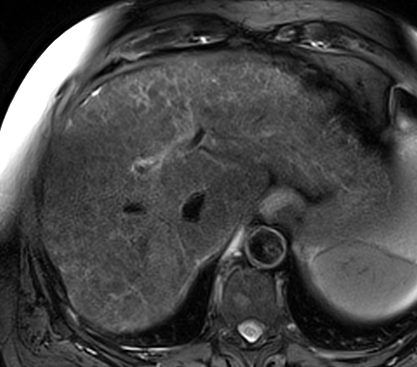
MRI abdomen, liver protocol with an extracellular gadolinium agent, seven matched axial images.
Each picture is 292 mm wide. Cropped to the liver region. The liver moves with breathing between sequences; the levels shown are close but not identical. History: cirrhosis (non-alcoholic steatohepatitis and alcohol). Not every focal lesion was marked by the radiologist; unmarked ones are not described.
(1/7) Fat-suppressed T2. A lesion of 28 mm in segment 7 is slightly brighter than the liver on T2.
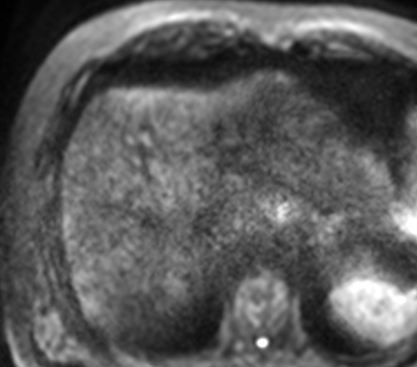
(2/7) DWI at high b-value, b800. The lesion is not visible on high b-value diffusion.
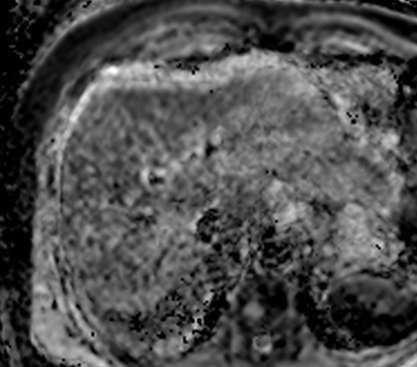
(3/7) ADC map. The lesion is not visible on the ADC map.
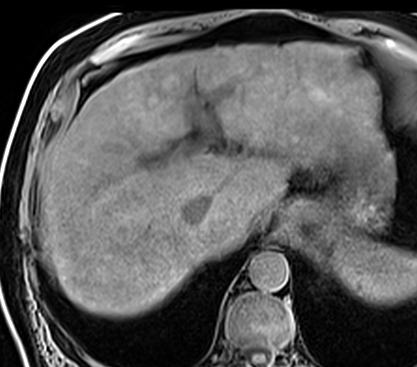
(4/7) Pre-contrast T1 with fat suppression. The lesion has no correlate on pre-contrast T1.
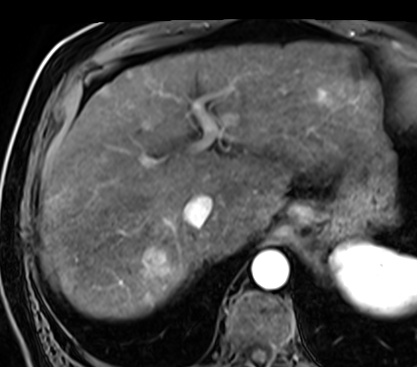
(5/7) Arterial phase T1 with fat suppression. The lesion shows arterial phase hyperenhancement.
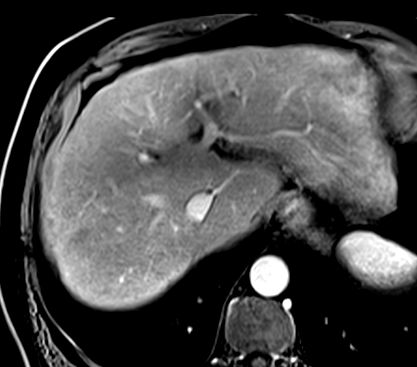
(6/7) T1 fat-sat after contrast, portal venous phase. The lesion shows subtle washout in the portal venous phase and shows no capsule.
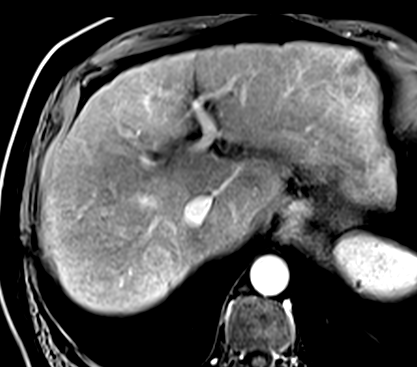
(7/7) Fat-suppressed T1, delayed phase. The lesion is about isointense to the liver in the delayed phase.
Findings: No restricted diffusion is seen.
Summary: Lesion of 28 mm in segment 7. LI-RADS LR-5. Biopsy showed well differentiated hepatocellular carcinoma.